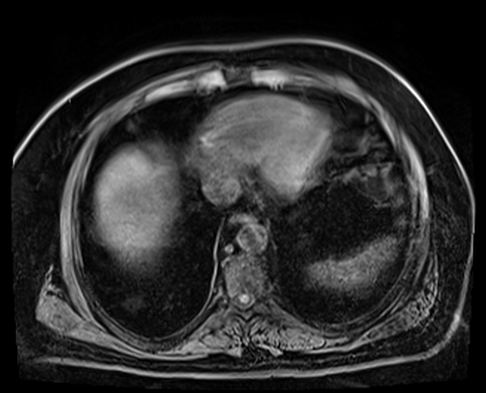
Liver MRI, pre-contrast T1 with fat suppression, seven axial slices through the liver from superior to inferior.
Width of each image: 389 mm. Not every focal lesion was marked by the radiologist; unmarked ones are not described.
(1/7)
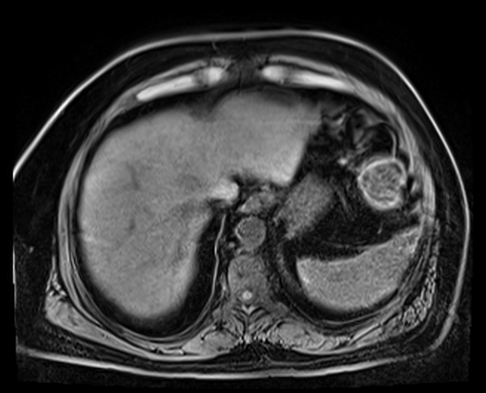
(2/7)
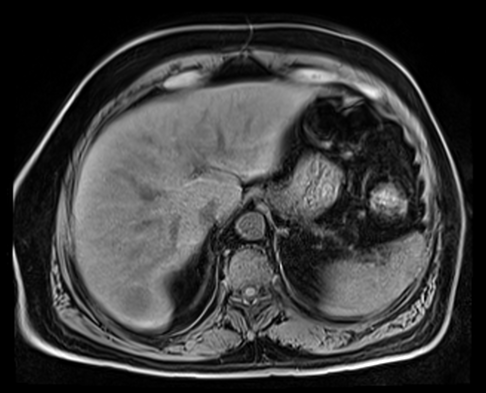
(3/7) A lesion of 50 mm in segments 6 and 7 is hypointense on pre-contrast T1.
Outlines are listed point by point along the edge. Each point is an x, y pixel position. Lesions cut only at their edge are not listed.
The outline of the lesion in segments 6 and 7 runs through 135,288 146,289 153,293 160,303 159,319 153,322 133,321 127,315 124,309 124,297 129,292 131,292 132,289.
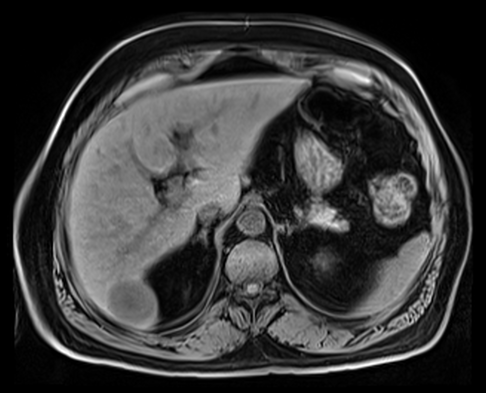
(4/7) The lesion in segments 6 and 7 is seen again. The outline of the lesion in segments 6 and 7 runs through 119,277 139,279 156,297 157,309 154,322 145,327 136,327 134,324 120,321 112,314 111,309 106,305 106,292 112,280.
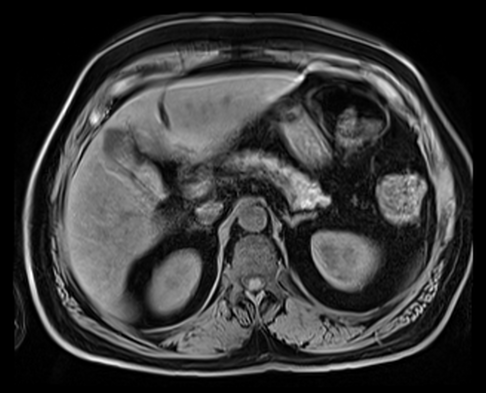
(5/7)
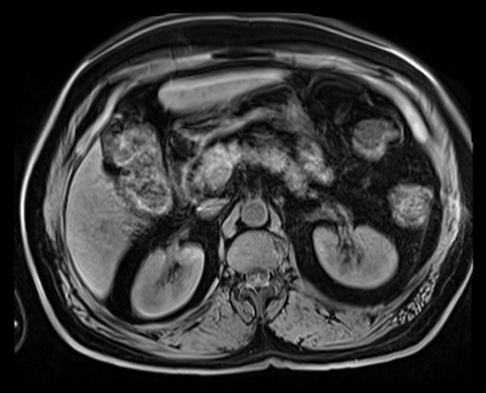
(6/7)
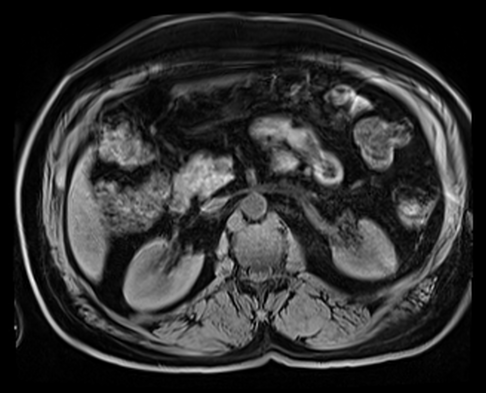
(7/7)
- Findings: The 14 mm lesion in segment 1 has no correlate on pre-contrast T1.
- Impression: Marked on the whole exam (two): 14 mm lesion in segment 1, LR-5, HCC by imaging; lesion of 50 mm in segments 6 and 7, LR-5, HCC by imaging. Recorded pattern: single tumor with satellite nodules; Barcelona criteria: beyond early stage. Background: cirrhosis. Background liver as recorded for the exam: mild cirrhotic distortion.